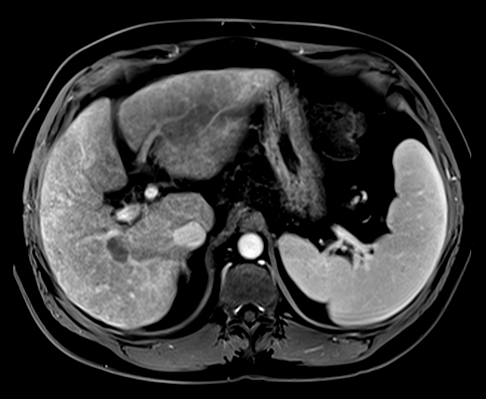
Hepatic MRI, axial slice.
Delayed phase T1 with fat suppression.
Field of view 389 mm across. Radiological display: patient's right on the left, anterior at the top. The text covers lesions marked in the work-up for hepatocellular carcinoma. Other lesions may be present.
29 mm segment 7 nodule. It is darker than the liver in the delayed phase (washout) and is bordered by an enhancing capsule. With all sequences, the radiologist's category is LI-RADS category LR-5 (definitely HCC). Diagnosed as hepatocellular carcinoma on imaging.